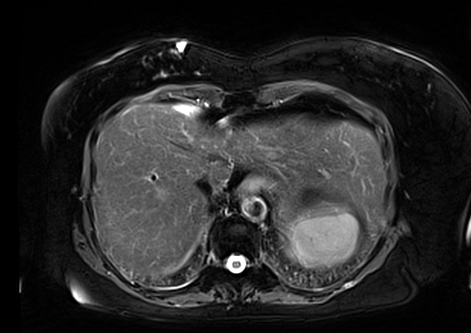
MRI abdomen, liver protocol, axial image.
T2 with fat suppression.
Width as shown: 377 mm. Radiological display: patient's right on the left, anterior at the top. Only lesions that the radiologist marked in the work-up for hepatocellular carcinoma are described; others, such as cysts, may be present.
A 1.6 cm segment VIII nodule is seen. It is mildly hyperintense on T2. It is cut away from its widest part here.
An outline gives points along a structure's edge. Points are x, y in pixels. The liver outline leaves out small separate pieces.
Outline of the nodule: 161,189 163,189 165,193 164,200 161,200 158,197. Recorded as hepatocellular carcinoma.
The liver's border passes through 141,108 163,108 216,133 239,131 289,118 305,118 317,127 333,124 358,127 372,138 378,155 379,177 381,179 379,219 377,222 369,222 359,206 347,194 320,185 297,185 282,176 255,168 245,162 237,162 216,155 218,162 230,174 225,185 219,190 203,191 203,223 190,254 166,275 146,275 129,269 114,257 103,235 98,206 98,191 100,188 98,158 103,142 112,126 130,112.